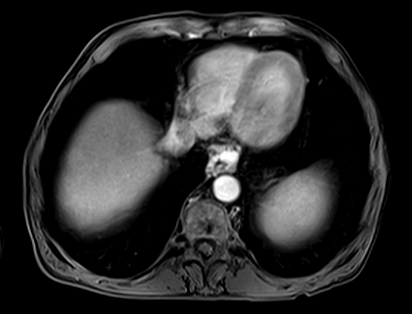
MRI abdomen, liver protocol, axial image.
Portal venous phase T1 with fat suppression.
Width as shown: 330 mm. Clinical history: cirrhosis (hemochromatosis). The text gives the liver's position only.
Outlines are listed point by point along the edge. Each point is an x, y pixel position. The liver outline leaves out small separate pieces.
Liver outline: (106, 101) (139, 102) (153, 111) (156, 117) (156, 128) (153, 135) (153, 141) (169, 161) (169, 174) (159, 190) (151, 198) (139, 205) (131, 214) (128, 221) (126, 221) (116, 233) (111, 236) (98, 238) (96, 236) (84, 236) (75, 230) (71, 221) (59, 206) (59, 193) (61, 190) (62, 163) (66, 155) (74, 144) (84, 120) (96, 107).